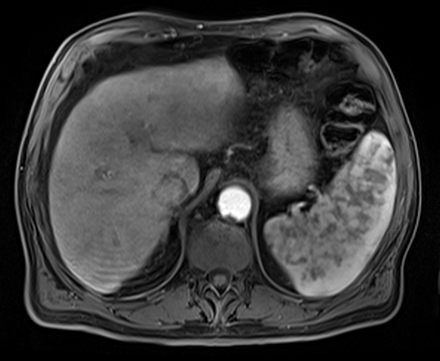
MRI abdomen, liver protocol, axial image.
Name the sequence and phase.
Fat-suppressed T1, arterial phase.
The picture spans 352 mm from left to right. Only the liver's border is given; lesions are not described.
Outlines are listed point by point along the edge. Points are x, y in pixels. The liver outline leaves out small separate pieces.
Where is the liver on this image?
The liver's border passes through 214,63 218,63 226,67 232,82 232,88 221,111 220,118 217,123 217,132 211,141 196,147 169,147 167,145 156,144 149,148 151,154 156,154 159,157 182,158 184,160 191,161 196,169 194,184 190,187 188,181 178,172 163,172 156,179 148,192 150,199 154,204 166,209 165,221 153,242 144,254 139,257 138,260 113,285 107,288 101,288 89,282 84,279 65,258 60,247 53,219 53,169 57,151 66,126 80,105 95,90 111,81 135,74 142,74 144,72 162,72 176,71 178,69 185,68 201,68.